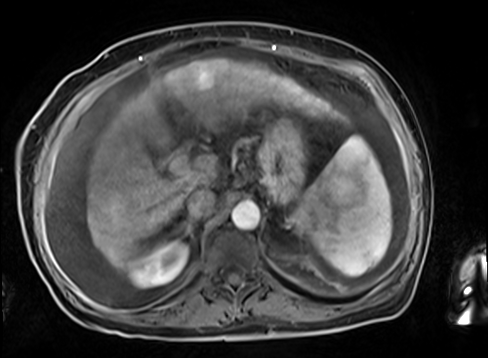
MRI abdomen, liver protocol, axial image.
Arterial phase T1 with fat suppression.
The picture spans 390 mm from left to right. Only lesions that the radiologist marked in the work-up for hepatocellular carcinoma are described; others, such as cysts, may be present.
- Findings: 1.8 cm segment 3 lesion. It is hyperenhancing in the arterial phase.
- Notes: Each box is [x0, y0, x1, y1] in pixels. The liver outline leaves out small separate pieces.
The liver lies within [89, 88, 214, 267]. A separate part of the liver in this plane: [166, 60, 345, 132].